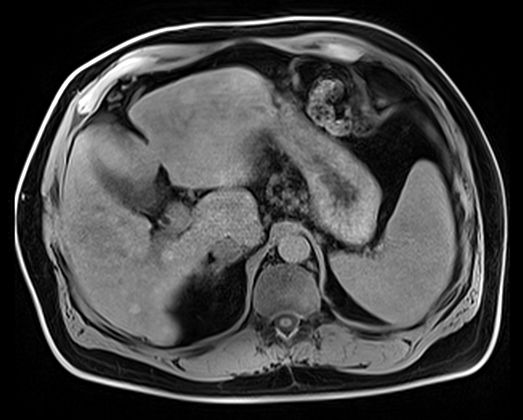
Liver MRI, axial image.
Fat-suppressed T1 before contrast.
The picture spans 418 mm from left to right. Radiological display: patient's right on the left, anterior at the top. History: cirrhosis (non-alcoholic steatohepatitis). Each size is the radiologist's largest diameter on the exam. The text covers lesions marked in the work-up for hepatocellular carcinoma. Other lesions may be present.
Reading: This image shows a lesion of 32 mm in segment 4. It can be seen on pre-contrast T1.
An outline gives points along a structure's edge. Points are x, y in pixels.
The outline of the lesion runs through 105,143 114,144 126,154 126,164 128,169 124,175 121,175 118,172 113,172 108,167 103,166 101,163 100,146.
IMPRESSION: With all sequences, the radiologist's category is LI-RADS category LR-5 (definitely HCC). HCC by imaging criteria.